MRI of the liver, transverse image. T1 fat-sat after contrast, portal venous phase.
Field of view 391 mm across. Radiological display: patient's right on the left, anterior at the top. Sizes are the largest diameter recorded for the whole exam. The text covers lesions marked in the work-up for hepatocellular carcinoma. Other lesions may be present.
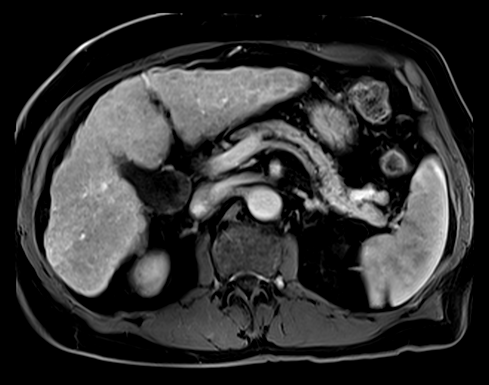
{"findings": "A lesion of 45 mm in segment IV is seen. It is about isointense to the liver in the portal venous phase and has no enhancing capsule. Washout in the portal venous phase was recorded for this lesion and is subtle at most on this image.",
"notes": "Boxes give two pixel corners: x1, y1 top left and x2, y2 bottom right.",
"position": "Position of the lesion: x1=96 y1=100 x2=143 y2=138.", "impression": "With all sequences, the radiologist's category is LR-5, definitely HCC. HCC by imaging criteria."}